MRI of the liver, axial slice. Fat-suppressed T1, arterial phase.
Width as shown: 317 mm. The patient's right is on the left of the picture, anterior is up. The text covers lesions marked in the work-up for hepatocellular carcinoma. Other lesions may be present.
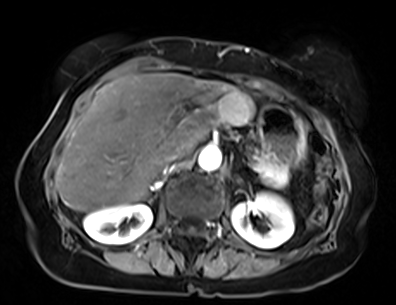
A 32 mm mass in the liver is seen. It shows arterial phase hyperenhancement.
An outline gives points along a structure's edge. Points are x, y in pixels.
Outline of the mass: (231, 93) (247, 94) (252, 101) (253, 116) (246, 123) (241, 125) (233, 125) (222, 116) (220, 111) (221, 100). On the whole exam it was read as LR-5 (definitely HCC). Biopsy showed moderately differentiated hepatocellular carcinoma.